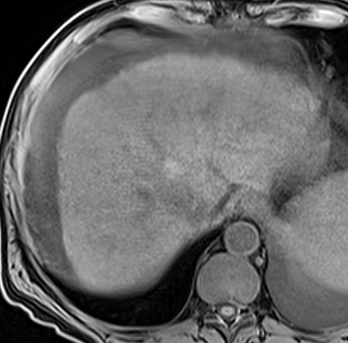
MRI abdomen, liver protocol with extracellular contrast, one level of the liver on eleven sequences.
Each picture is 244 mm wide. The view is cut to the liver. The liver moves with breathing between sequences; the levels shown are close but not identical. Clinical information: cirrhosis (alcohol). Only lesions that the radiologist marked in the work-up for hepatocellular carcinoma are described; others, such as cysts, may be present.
Image 1 of 11: Fat-suppressed T1 before contrast. A nodule of 28 mm in segment VIII has low signal on pre-contrast T1.
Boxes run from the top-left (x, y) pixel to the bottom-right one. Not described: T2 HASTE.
Position of the 28 mm nodule in segment VIII: (160, 181) to (195, 214).
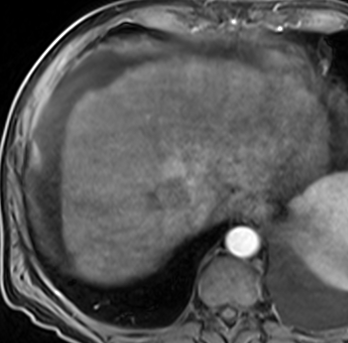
Image 2 of 11: First of three arterial acquisitions.
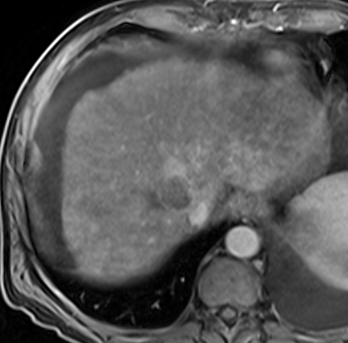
Image 3 of 11: Second of three arterial acquisitions.
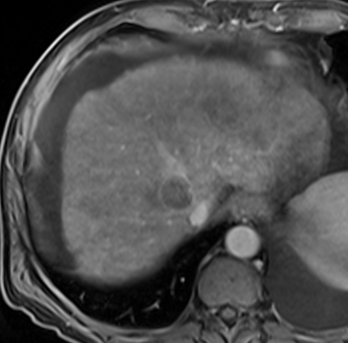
Image 4 of 11: Arterial phase, third of three in one breath-hold. The 28 mm nodule in segment VIII is darker than the liver in the arterial phase. Bounding box of the 28 mm nodule in segment VIII: (161, 175) to (192, 210).
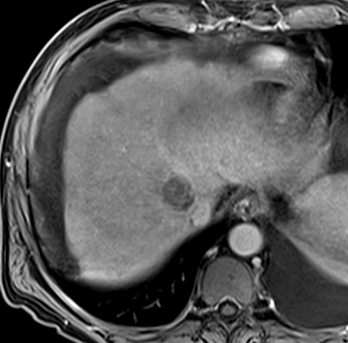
Image 5 of 11: Fat-suppressed T1, portal venous phase. The 28 mm nodule in segment VIII is darker than the liver in the portal venous phase. Bounding box of the 28 mm nodule in segment VIII: (164, 176) to (193, 210).
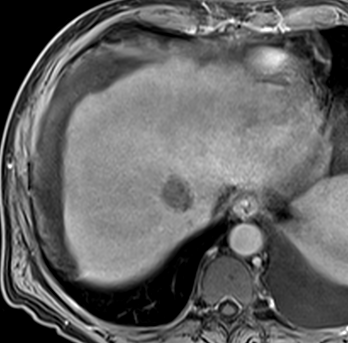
Image 6 of 11: T1 fat-sat after contrast, delayed phase. The 28 mm nodule in segment VIII is darker than the liver in the delayed phase. Position of the 28 mm nodule in segment VIII: (162, 174) to (195, 212).
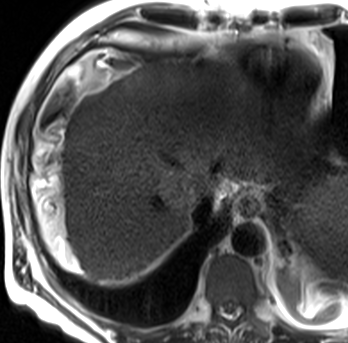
Image 7 of 11: T2 HASTE.
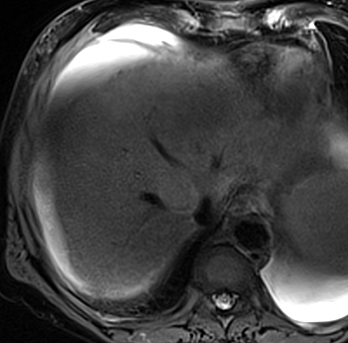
Image 8 of 11: T2 fat-sat. The 28 mm nodule in segment VIII is slightly brighter than the liver on T2. The 28 mm nodule in segment VIII lies within (160, 177) to (196, 213).
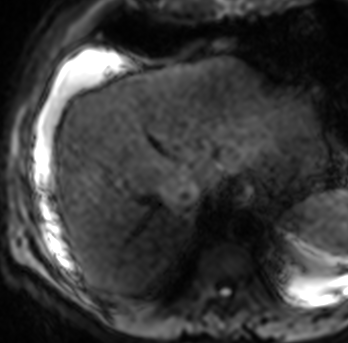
Image 9 of 11: DWI at low b-value, b50. Bounding box of the 28 mm nodule in segment VIII: (165, 175) to (199, 209).
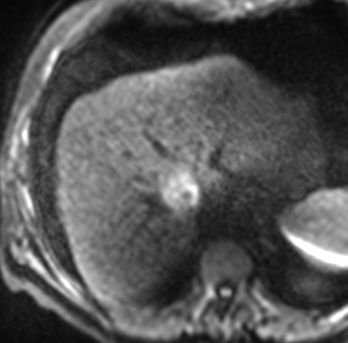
Image 10 of 11: Diffusion-weighted, high b-value, b800. The 28 mm nodule in segment VIII is much brighter than the liver on high b-value diffusion. The 28 mm nodule in segment VIII lies within (165, 175) to (199, 209).
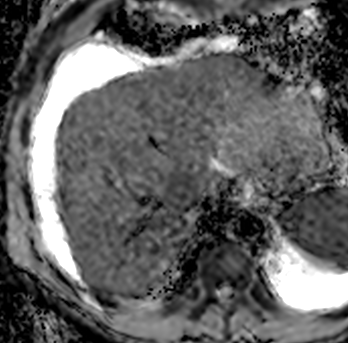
Image 11 of 11: ADC map. The 28 mm nodule in segment VIII can be seen on the ADC map. Position of the 28 mm nodule in segment VIII: (167, 173) to (195, 207).
Reading: An enhancing capsule was recorded for this lesion. Arterial phase hyperenhancement was recorded for this lesion but is not obvious on these images.
Summary: 28 mm nodule in segment VIII. Also recorded: necrosis. LR-5, definitely HCC. Tissue diagnosis: HCC. A further 24 mm nodule in segment VIII is also in view (LR-5, biopsy-proven HCC).